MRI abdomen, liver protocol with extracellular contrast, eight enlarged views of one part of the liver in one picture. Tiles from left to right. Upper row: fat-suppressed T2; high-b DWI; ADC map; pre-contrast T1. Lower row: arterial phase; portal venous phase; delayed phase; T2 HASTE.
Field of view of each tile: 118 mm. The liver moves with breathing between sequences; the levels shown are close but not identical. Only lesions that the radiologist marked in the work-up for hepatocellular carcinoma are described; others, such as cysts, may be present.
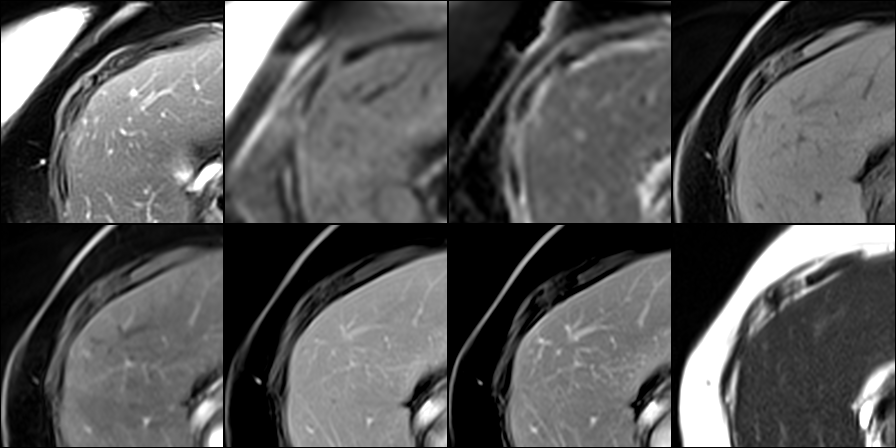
Summary: This patient had no HCC. Chronic liver disease without cirrhosis.